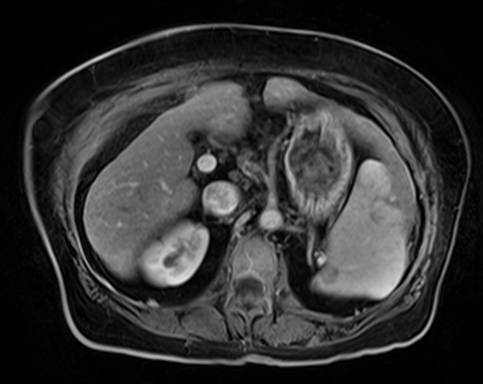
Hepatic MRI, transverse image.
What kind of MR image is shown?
T1 fat-sat after contrast, arterial phase.
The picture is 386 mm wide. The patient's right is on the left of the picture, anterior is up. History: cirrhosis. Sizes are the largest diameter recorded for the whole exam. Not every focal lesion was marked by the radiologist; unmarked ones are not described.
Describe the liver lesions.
A 4.4 cm segment 4 mass is seen. It is darker than the liver in the arterial phase. This slice passes off its center. Arterial phase hyperenhancement was recorded for this lesion but is not obvious on this image.
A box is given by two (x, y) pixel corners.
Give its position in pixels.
Position of the mass: (207, 113)-(241, 140).